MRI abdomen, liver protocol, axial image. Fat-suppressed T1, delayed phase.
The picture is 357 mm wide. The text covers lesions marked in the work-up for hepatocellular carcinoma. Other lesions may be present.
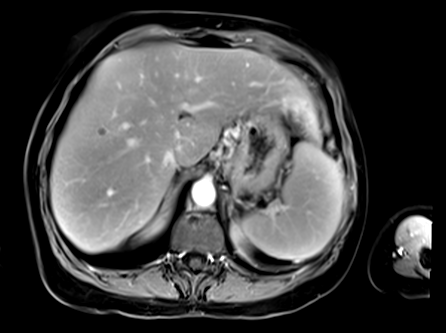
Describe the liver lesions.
A 12 mm lesion in segment VIII is seen. It is darker than the liver in the delayed phase. The radiologist also recorded an enhancing capsule in the delayed phase.
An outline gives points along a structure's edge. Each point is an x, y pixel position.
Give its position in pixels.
The outline of the lesion runs through 99,127 104,127 107,129 107,133 105,135 98,134.